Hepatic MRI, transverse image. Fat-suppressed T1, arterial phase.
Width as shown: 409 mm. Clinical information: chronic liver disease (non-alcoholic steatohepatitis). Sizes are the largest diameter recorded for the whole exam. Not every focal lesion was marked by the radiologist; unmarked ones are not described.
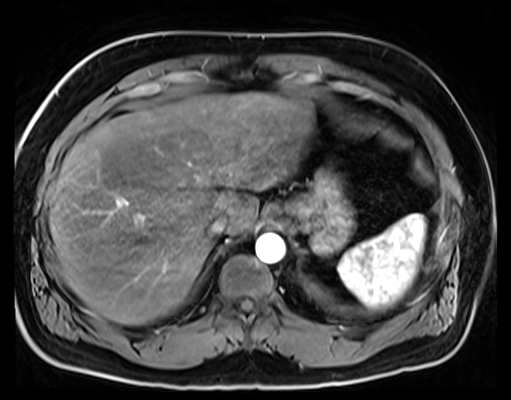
Impression: No HCC was found on this exam.
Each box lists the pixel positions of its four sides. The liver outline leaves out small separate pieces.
The liver lies within left=54, top=95, right=313, bottom=317.